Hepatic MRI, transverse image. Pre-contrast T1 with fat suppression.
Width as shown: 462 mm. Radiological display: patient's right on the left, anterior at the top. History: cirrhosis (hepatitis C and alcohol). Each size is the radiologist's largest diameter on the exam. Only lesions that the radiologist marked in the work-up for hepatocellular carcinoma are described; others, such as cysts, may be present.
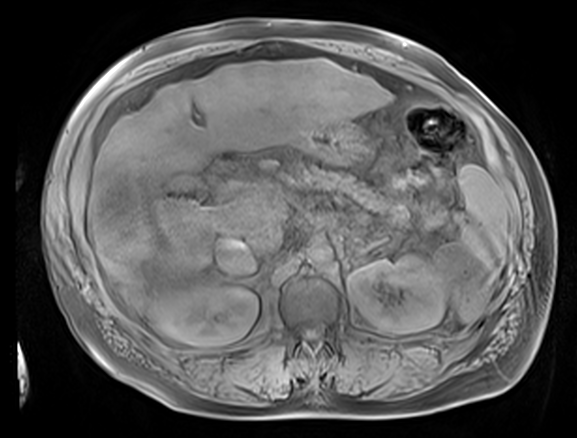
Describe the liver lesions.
No hepatocellular carcinoma was diagnosed in this patient.